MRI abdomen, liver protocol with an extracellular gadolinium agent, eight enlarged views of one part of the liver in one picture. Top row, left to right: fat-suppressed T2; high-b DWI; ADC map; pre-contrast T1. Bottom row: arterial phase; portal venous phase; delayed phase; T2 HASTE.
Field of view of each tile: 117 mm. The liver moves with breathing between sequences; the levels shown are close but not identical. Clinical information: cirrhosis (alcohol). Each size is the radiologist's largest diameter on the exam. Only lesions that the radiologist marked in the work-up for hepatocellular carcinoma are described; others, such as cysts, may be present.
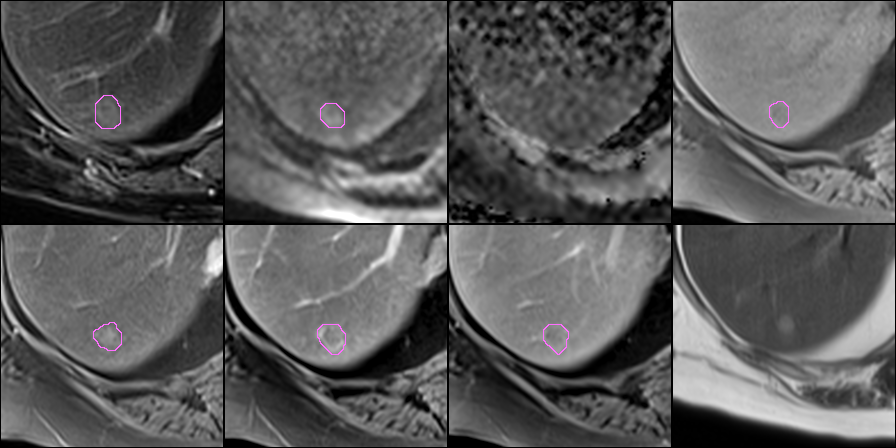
- Findings: A nodule of 16 mm in segment VII is seen. It is brighter than the liver on T2. It has high signal on high b-value diffusion. It has nearly the same signal as the liver on pre-contrast T1. It enhances more than the liver in the arterial phase. It has nearly the same signal as the liver in the portal venous phase and is bordered by an enhancing capsule. It is about isointense to the liver in the delayed phase. It cannot be told from the liver on the ADC map. The radiologist also recorded washout, which is at most subtle on these views.
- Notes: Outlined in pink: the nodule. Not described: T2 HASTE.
- Impression: 16 mm nodule in segment VII. Major LI-RADS features recorded: arterial phase hyperenhancement, washout and an enhancing capsule. Further features on the exam: fat in the lesion. LR-5, definitely HCC. Diagnosed as hepatocellular carcinoma on imaging.